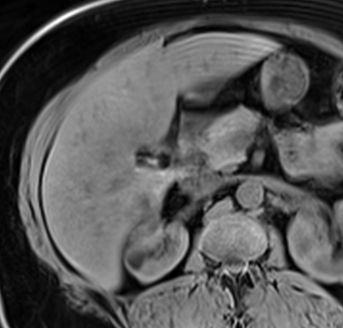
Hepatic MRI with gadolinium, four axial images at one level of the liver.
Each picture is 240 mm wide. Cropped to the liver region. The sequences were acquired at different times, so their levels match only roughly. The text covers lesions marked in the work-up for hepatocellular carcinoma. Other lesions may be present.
Image 1: Unenhanced T1 fat-sat. A 30 mm lesion in segment VII has low signal on pre-contrast T1.
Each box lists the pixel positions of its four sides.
The lesion lies within left=131, top=197, right=161, bottom=226.
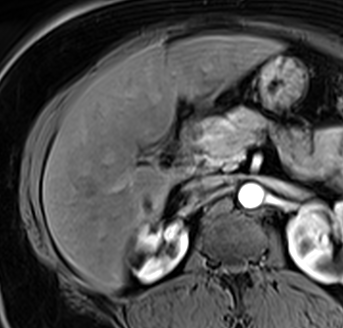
Image 2: T1 fat-sat after contrast, arterial phase. The lesion is darker than the liver in the arterial phase. Position of the lesion: left=141, top=189, right=163, bottom=219.
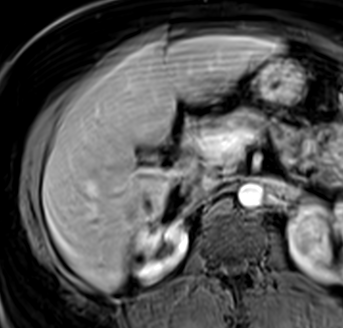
Image 3: Fat-suppressed T1, portal venous phase. The lesion shows washout in the portal venous phase. Bounding box of the lesion: left=125, top=193, right=159, bottom=224.
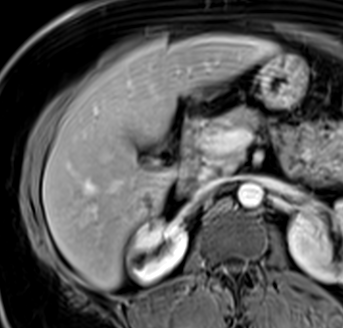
Image 4: Delayed phase T1 with fat suppression. The lesion shows washout in the delayed phase. The lesion lies within left=127, top=191, right=155, bottom=219.
Arterial phase hyperenhancement was recorded for this lesion but is not obvious on these images. Major features: arterial phase hyperenhancement and washout. Also recorded: fat in the lesion. LI-RADS LR-5. Biopsy: well differentiated hepatocellular carcinoma.